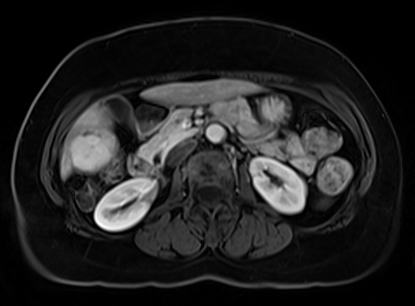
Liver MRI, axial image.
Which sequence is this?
Arterial phase T1 with fat suppression.
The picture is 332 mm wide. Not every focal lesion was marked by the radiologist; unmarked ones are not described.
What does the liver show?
This image shows a 47 mm segment 5 mass. It enhances more than the liver in the arterial phase.
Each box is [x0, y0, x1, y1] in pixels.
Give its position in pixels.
The mass lies within [70, 128, 116, 171].
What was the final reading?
On the whole exam it was read as LI-RADS category LR-5 (definitely HCC). Biopsy: well differentiated hepatocellular carcinoma.